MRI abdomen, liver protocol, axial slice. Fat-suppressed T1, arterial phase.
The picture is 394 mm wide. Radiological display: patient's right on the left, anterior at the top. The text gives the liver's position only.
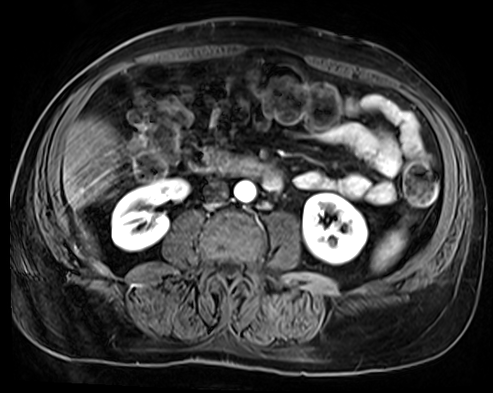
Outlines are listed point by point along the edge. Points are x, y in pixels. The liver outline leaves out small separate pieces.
Liver outline: (85, 124) (101, 124) (109, 130) (113, 139) (115, 156) (111, 169) (111, 179) (105, 188) (88, 201) (81, 204) (74, 204) (68, 196) (66, 186) (67, 154) (74, 132).